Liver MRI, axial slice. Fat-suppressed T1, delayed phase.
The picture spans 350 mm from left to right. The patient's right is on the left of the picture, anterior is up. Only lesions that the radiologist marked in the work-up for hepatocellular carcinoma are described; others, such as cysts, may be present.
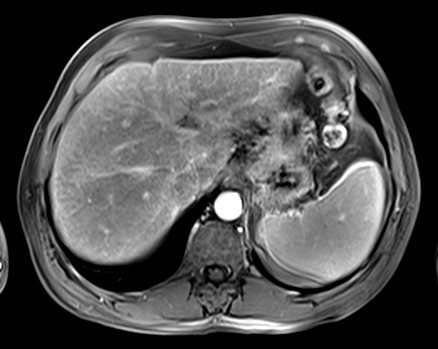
{"findings": "A 32 mm observation in segment 7 is seen. It has nearly the same signal as the liver in the delayed phase and has an enhancing capsule. Washout in the delayed phase was recorded for this lesion and is subtle at most on this image.",
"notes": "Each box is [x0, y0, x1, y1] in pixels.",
"position": "Position of the observation: [164, 175, 196, 207]."}